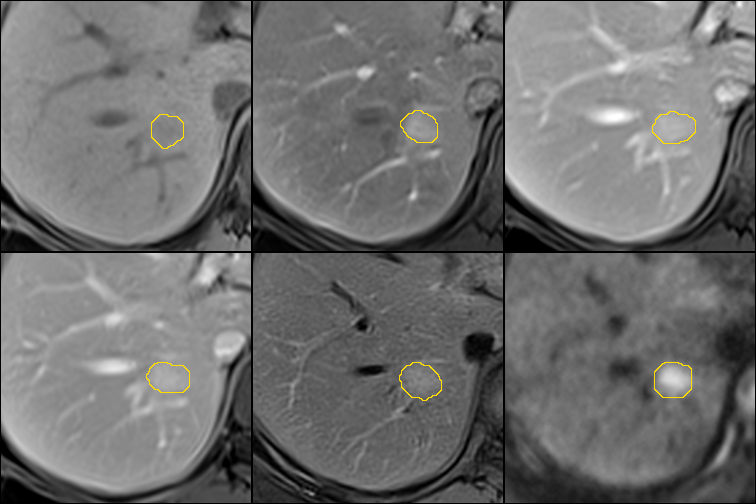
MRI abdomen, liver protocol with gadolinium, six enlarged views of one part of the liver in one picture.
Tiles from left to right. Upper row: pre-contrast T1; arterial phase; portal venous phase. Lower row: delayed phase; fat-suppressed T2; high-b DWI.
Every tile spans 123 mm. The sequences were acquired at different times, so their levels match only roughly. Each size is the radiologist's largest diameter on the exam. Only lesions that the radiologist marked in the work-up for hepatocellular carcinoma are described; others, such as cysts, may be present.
Reading: There is a lesion of 21 mm in segment 7. It has low signal on pre-contrast T1. It is hyperenhancing in the arterial phase. It is brighter than the liver in the portal venous phase and shows no capsule. It is brighter than the liver in the delayed phase. It is brighter than the liver on T2. It is hyperintense on high b-value diffusion. Washout was recorded for this lesion but is not obvious on these views.
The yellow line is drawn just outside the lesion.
Impression: 21 mm segment 7 lesion. Major LI-RADS features recorded: arterial phase hyperenhancement and washout. LI-RADS LR-5. Biopsy: well differentiated hepatocellular carcinoma.